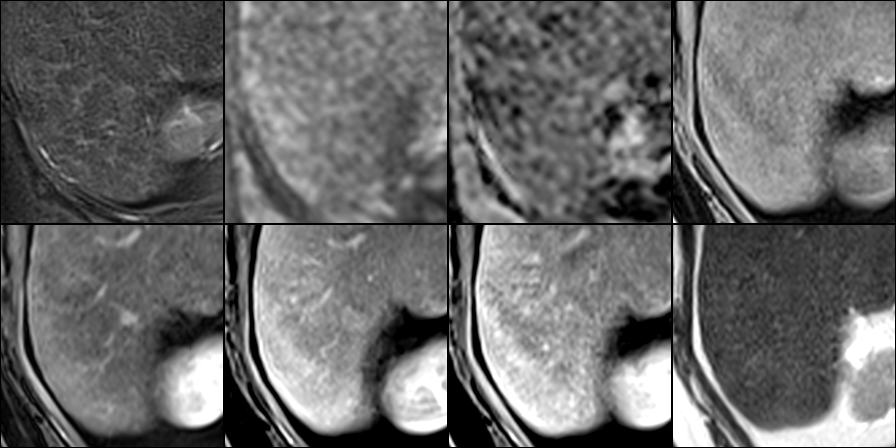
Liver MRI with an extracellular gadolinium agent, a panel of eight enlarged axial views of the same region.
Tiles from left to right. Upper row: fat-suppressed T2; high-b DWI; ADC map; pre-contrast T1. Lower row: arterial phase; portal venous phase; delayed phase; T2 HASTE.
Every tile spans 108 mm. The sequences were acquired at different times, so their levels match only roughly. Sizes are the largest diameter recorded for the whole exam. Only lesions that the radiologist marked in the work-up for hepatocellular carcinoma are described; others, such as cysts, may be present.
Description: This image shows a 12 mm nodule in segment VI. It is mildly hyperintense on T2. It enhances more than the liver in the arterial phase. It has nearly the same signal as the liver in the portal venous phase and shows no capsule. It has nearly the same signal as the liver in the delayed phase. It has no correlate on high b-value diffusion, on the ADC map or on pre-contrast T1. The radiologist also recorded washout, which is at most subtle on these views. There is no restricted diffusion.
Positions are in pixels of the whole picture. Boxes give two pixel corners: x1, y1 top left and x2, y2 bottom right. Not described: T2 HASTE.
On the fat-suppressed T2 tile, the nodule lies within x1=119 y1=87 x2=133 y2=101.
Conclusion: Nodule of 12 mm in segment VI. LR-5 (definitely HCC). Diagnosed as hepatocellular carcinoma on imaging.